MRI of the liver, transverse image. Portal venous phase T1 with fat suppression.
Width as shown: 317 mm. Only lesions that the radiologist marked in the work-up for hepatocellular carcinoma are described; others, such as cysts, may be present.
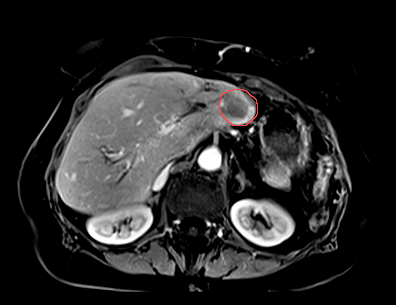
Reading: An observation of 32 mm in the liver is seen. It shows washout in the portal venous phase and has an enhancing capsule.
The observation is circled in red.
Impression: On the whole exam it was read as LR-5, definitely HCC. Tissue diagnosis: moderately differentiated HCC.